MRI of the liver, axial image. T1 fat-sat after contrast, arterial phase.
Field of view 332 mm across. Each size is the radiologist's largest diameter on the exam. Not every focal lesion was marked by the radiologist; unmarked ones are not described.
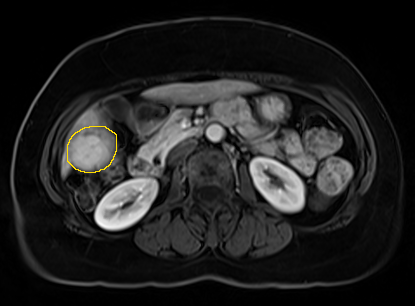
FINDINGS: An observation of 47 mm in segment V is seen. It shows arterial phase hyperenhancement.
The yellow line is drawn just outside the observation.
Summary: With all sequences, the radiologist's category is LI-RADS LR-5. Biopsy showed well differentiated hepatocellular carcinoma.